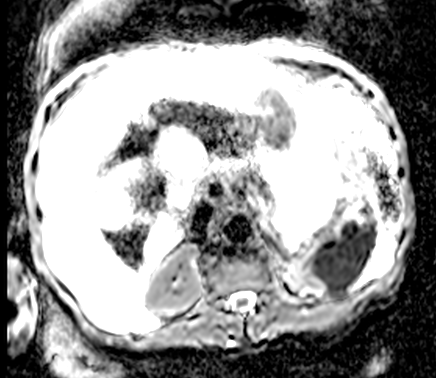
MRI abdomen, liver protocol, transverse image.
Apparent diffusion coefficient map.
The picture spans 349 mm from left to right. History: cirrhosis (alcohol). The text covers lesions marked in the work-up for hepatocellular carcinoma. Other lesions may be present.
No hepatocellular carcinoma was diagnosed in this patient.